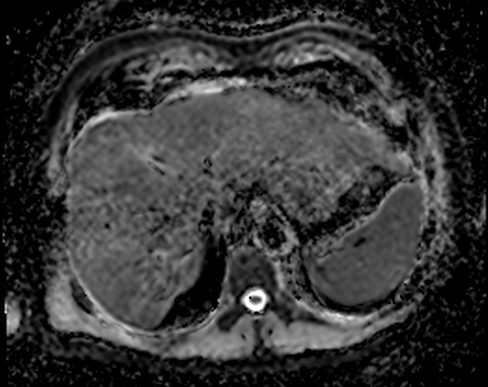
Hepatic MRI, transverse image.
ADC map.
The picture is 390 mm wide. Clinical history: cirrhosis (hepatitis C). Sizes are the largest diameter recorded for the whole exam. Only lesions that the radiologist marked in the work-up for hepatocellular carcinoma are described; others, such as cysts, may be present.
This image shows a 70 mm segment 8 lesion. It is visible on the ADC map. It is cut away from its widest part here.
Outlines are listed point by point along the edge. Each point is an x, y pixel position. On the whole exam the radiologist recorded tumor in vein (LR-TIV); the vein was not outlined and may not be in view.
Outline of the lesion: 126,155 134,155 150,173 158,175 164,181 164,185 158,193 147,202 138,199 130,193 123,193 115,187 115,166.